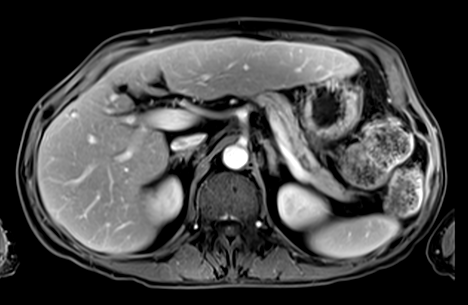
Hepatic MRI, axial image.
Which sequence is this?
Delayed phase T1 with fat suppression.
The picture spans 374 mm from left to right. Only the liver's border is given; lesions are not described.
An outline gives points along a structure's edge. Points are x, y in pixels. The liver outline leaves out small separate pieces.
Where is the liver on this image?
The outline of the liver runs through 197,38 243,38 245,40 282,40 322,44 349,57 353,65 351,70 338,76 307,79 274,91 261,92 255,95 233,98 201,98 185,92 173,91 165,100 141,98 139,101 140,107 150,114 156,114 157,127 169,150 168,166 151,189 151,212 156,224 154,242 144,251 135,254 121,254 87,248 75,242 52,222 41,200 37,186 37,151 50,120 81,90 121,59.